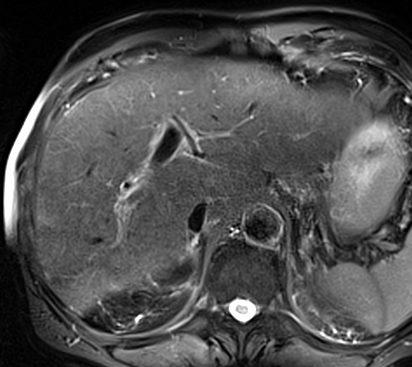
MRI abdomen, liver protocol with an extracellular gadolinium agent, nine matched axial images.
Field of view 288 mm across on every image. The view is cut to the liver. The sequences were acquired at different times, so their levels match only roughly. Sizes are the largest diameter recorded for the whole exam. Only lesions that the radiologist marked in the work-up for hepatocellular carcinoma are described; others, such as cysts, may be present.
(1/9) Fat-suppressed T2.
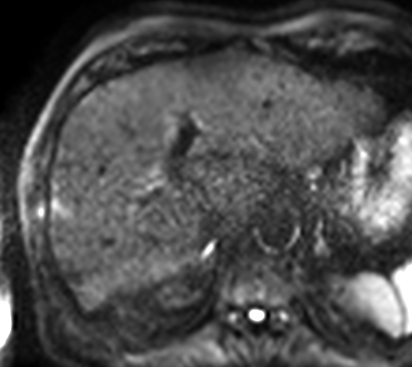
(2/9) Diffusion-weighted, high b-value (b = 800).
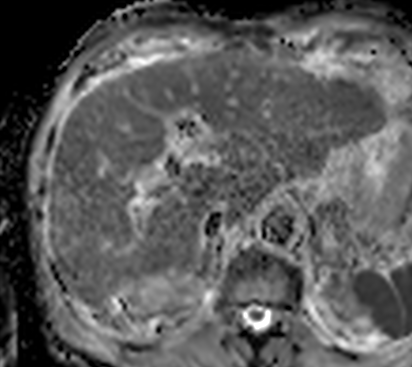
(3/9) ADC map.
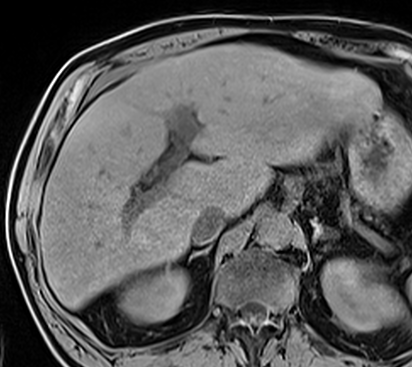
(4/9) Fat-suppressed T1 before contrast.
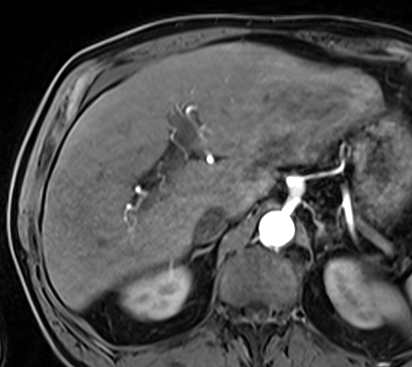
(5/9) First of three arterial acquisitions.
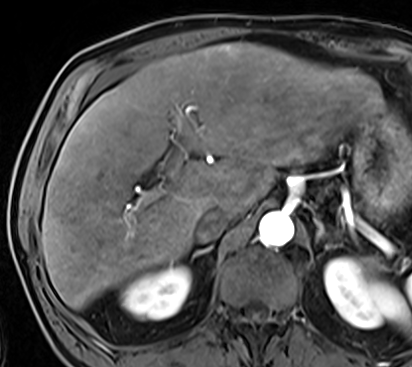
(6/9) Second of three arterial acquisitions.
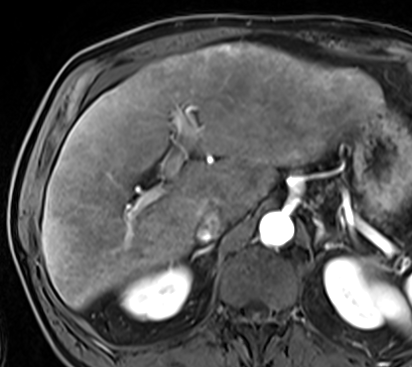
(7/9) Arterial phase, third of three in one breath-hold.
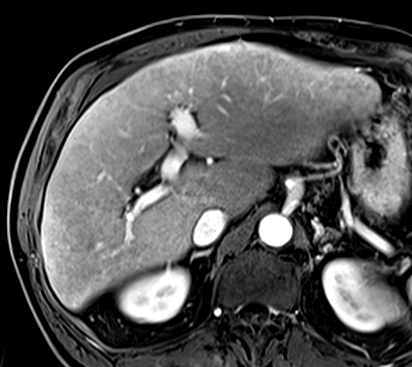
(8/9) Portal venous phase T1 with fat suppression.
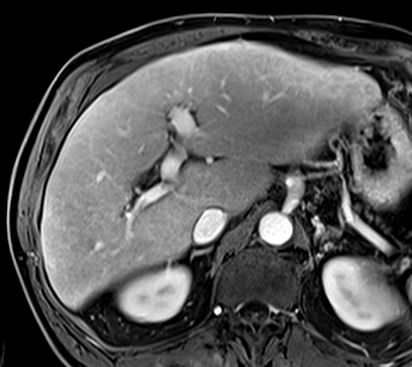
(9/9) Delayed phase T1 with fat suppression.
Impression: This patient had no HCC. Background: cirrhosis.